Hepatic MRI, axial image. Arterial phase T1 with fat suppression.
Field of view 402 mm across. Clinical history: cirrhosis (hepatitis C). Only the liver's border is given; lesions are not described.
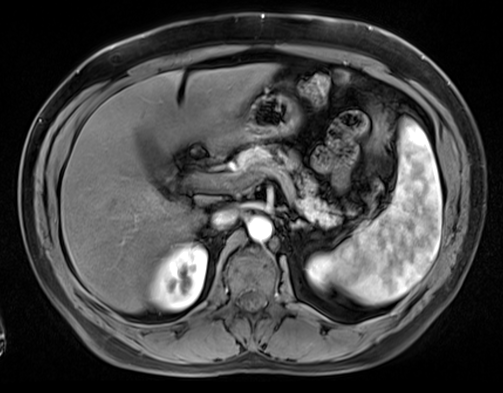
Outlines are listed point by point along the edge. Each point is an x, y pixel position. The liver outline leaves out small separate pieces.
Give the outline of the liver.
The outline of the liver runs through 251,66 272,66 275,69 247,97 226,126 216,133 197,136 162,150 155,142 147,126 142,126 134,132 134,145 144,166 147,183 152,190 164,201 172,201 191,211 200,212 201,219 190,230 184,240 166,251 154,264 146,282 144,300 140,308 134,311 115,306 90,289 79,275 71,259 64,229 65,179 85,129 94,115 107,103 143,82 180,72 174,102 177,106 182,107 186,99 189,81 193,75 249,68.